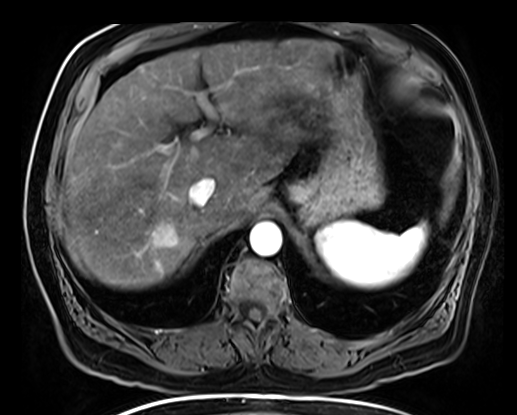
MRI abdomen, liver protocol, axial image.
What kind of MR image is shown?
Fat-suppressed T1, arterial phase.
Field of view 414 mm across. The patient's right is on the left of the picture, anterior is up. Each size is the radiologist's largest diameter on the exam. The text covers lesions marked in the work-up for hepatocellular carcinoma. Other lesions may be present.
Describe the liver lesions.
28 mm segment 7 lesion. It shows arterial phase hyperenhancement.
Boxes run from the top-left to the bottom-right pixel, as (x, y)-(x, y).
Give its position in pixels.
The lesion lies within (154, 223)-(178, 248).
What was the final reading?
With all sequences, the radiologist's category is LR-5, definitely HCC. Biopsy: well differentiated hepatocellular carcinoma.